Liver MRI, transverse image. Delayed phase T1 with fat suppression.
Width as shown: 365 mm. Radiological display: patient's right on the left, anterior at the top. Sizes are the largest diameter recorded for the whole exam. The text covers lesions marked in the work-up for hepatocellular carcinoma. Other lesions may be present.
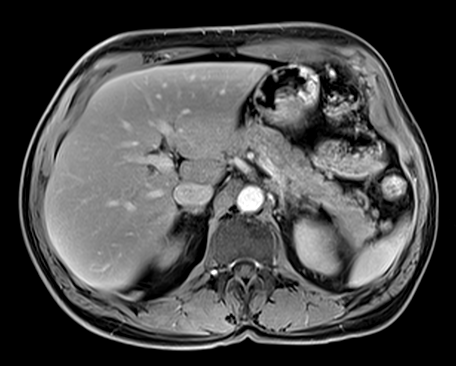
No hepatocellular carcinoma was diagnosed in this patient. Chronic liver disease without cirrhosis.